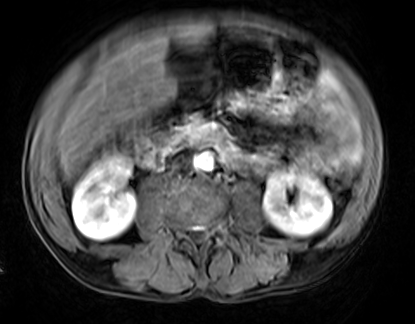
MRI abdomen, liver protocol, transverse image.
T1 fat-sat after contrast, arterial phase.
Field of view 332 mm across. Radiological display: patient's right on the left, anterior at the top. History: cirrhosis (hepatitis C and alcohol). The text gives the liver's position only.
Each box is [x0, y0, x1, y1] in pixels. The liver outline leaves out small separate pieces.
The liver lies within [64, 37, 169, 169]. Another part of it: [173, 30, 205, 40].